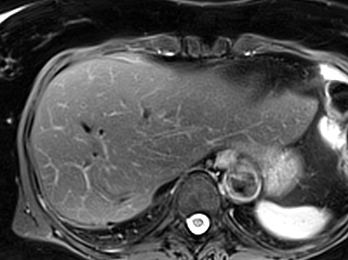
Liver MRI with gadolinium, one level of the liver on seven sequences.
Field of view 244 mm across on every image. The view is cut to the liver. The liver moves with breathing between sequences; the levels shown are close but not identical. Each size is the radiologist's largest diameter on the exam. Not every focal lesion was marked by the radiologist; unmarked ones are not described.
(1/7) T2 fat-sat.
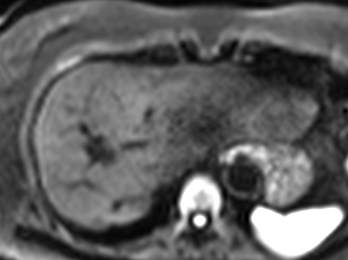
(2/7) Diffusion-weighted, high b-value, b800.
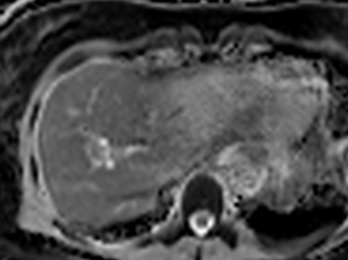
(3/7) ADC map.
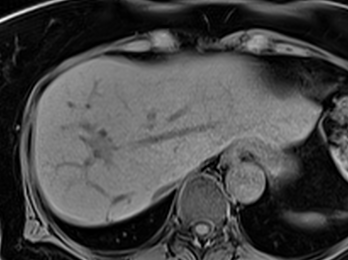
(4/7) Pre-contrast T1 with fat suppression.
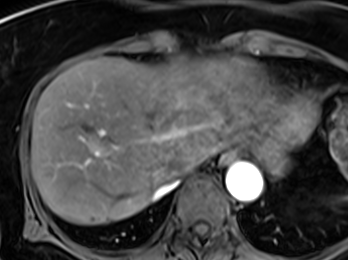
(5/7) Fat-suppressed T1, arterial phase.
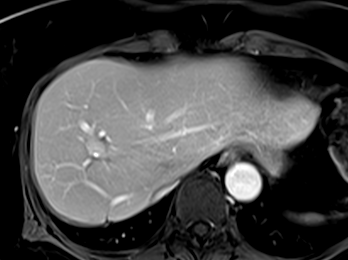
(6/7) Portal venous phase T1 with fat suppression.
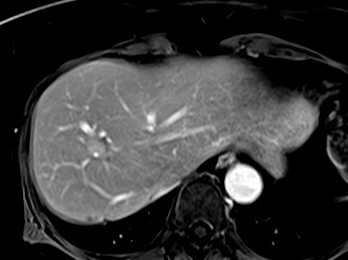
(7/7) Delayed phase T1 with fat suppression.
Impression: No HCC was found on this exam. No cirrhosis was recorded.